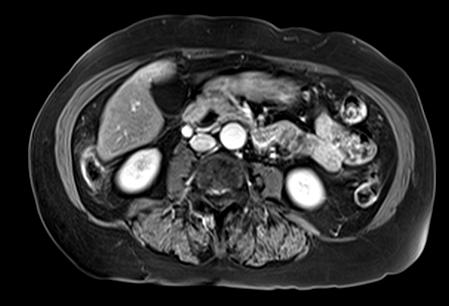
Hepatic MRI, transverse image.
Portal venous phase T1 with fat suppression.
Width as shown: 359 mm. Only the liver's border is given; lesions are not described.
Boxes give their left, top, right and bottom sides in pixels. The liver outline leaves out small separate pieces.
Bounding box of the liver: left=95, top=65, right=169, bottom=159.